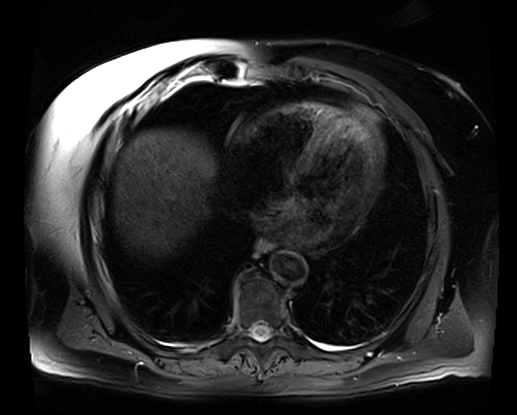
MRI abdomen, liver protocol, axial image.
T2 fat-sat.
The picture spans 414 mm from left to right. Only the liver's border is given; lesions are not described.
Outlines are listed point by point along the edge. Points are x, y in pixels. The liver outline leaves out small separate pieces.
The outline of the liver runs through (146, 134) (198, 137) (207, 159) (207, 173) (201, 181) (192, 223) (187, 229) (184, 237) (167, 252) (145, 253) (138, 249) (129, 240) (121, 224) (120, 209) (118, 207) (118, 177) (120, 175) (121, 163) (127, 153) (127, 150) (138, 139).